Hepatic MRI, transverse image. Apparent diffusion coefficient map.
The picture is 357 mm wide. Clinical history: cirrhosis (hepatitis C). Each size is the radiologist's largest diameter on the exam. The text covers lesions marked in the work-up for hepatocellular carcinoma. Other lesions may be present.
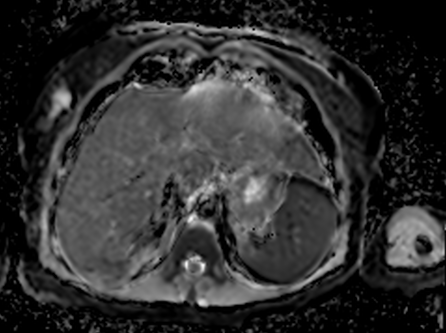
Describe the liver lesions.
There is a lesion of 12 mm in segment 8. It can be seen on the ADC map.